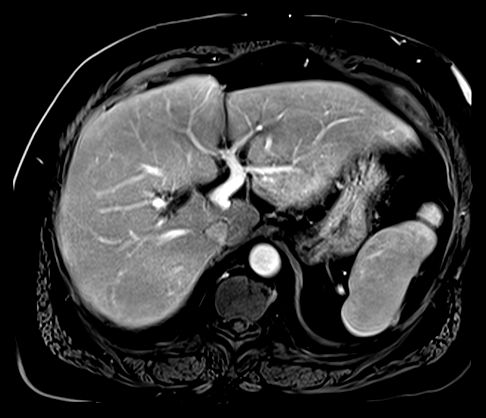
Hepatic MRI, axial slice.
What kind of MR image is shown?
T1 fat-sat after contrast, portal venous phase.
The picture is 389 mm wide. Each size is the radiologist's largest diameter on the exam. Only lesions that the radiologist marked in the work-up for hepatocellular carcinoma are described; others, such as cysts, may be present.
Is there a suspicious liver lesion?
No HCC was found on this exam. Chronic liver disease without cirrhosis.
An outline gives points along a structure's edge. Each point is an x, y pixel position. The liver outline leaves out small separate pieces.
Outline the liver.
The liver's border passes through (191, 77) (206, 77) (214, 80) (220, 94) (223, 110) (221, 129) (211, 157) (215, 174) (211, 178) (184, 184) (175, 189) (159, 190) (153, 194) (151, 207) (159, 215) (173, 215) (188, 203) (194, 193) (218, 209) (230, 209) (235, 202) (246, 203) (255, 210) (257, 218) (255, 223) (237, 241) (229, 244) (228, 235) (231, 225) (225, 218) (218, 218) (204, 226) (201, 232) (216, 246) (205, 258) (189, 286) (174, 306) (150, 324) (118, 322) (97, 310) (89, 302) (75, 280) (74, 272) (69, 264) (60, 229) (60, 212) (69, 175) (89, 130) (113, 108) (135, 96) (152, 92) (183, 78). Another part of it: (295, 83) (337, 83) (346, 86) (376, 104) (402, 126) (406, 127) (411, 132) (411, 137) (400, 143) (371, 141) (364, 147) (348, 152) (334, 166) (325, 181) (310, 195) (291, 205) (279, 205) (271, 202) (262, 196) (256, 188) (255, 180) (253, 178) (255, 166) (250, 158) (252, 153) (252, 140) (250, 136) (245, 134) (235, 134) (231, 130) (231, 116) (228, 97) (230, 95) (247, 92) (249, 90) (276, 89) (278, 87) (289, 86).